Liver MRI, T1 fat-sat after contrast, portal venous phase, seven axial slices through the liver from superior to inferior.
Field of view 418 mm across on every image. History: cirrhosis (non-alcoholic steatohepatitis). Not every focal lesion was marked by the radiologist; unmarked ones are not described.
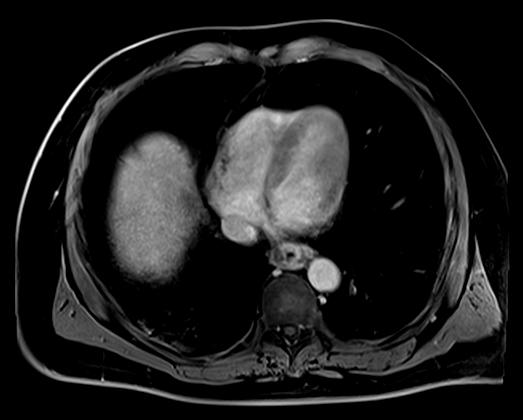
(1/7)
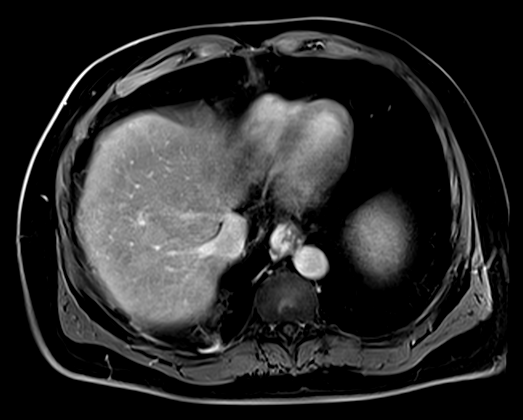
(2/7) A lesion of 26 mm in segment VIII shows no washout in the portal venous phase and has no enhancing capsule.
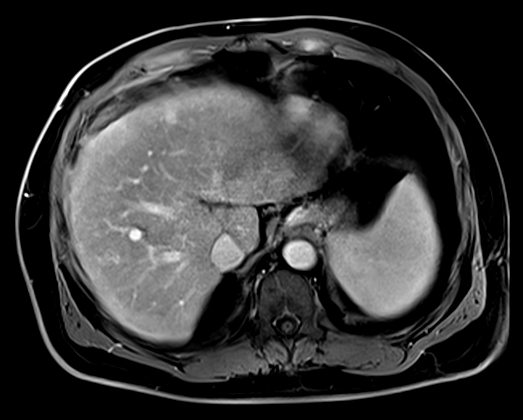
(3/7) A segment II lesion remains hyperintense to the liver in the portal venous phase without washout and shows no capsule.
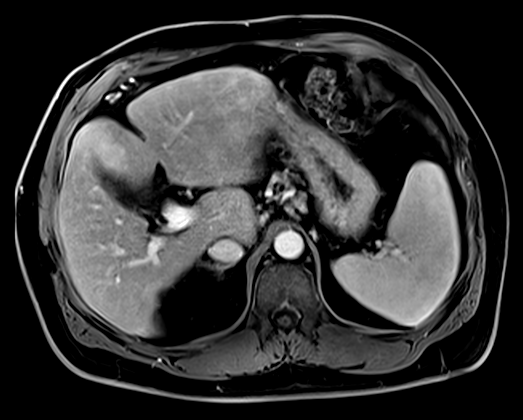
(4/7) A 32 mm segment IV lesion remains hyperintense to the liver in the portal venous phase without washout.
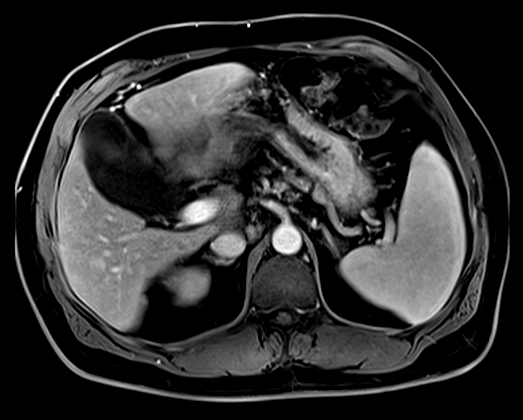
(5/7) A lesion of 21 mm in segment VI shows no washout in the portal venous phase and has no enhancing capsule.
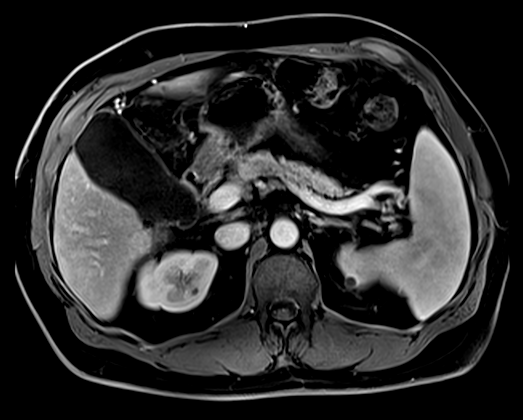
(6/7)
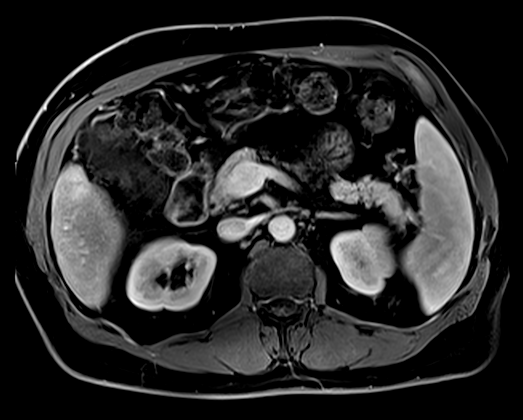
(7/7) An 18 mm lesion in segment V remains hyperintense to the liver in the portal venous phase without washout and shows no capsule.
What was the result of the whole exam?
Five lesions marked on this exam: lesion in segment II, LR-4, presumed dysplastic nodule; 26 mm segment VIII lesion, LR-3, presumed dysplastic nodule; 18 mm segment V lesion, LR-4, presumed dysplastic nodule; 21 mm lesion in segment VI, LR-3, presumed dysplastic nodule; 32 mm segment IV lesion, LR-5, HCC by imaging. Recorded pattern: single tumor; Barcelona criteria: early stage. The radiologist recorded moderate cirrhotic distortion and varices as a sign of portal hypertension.